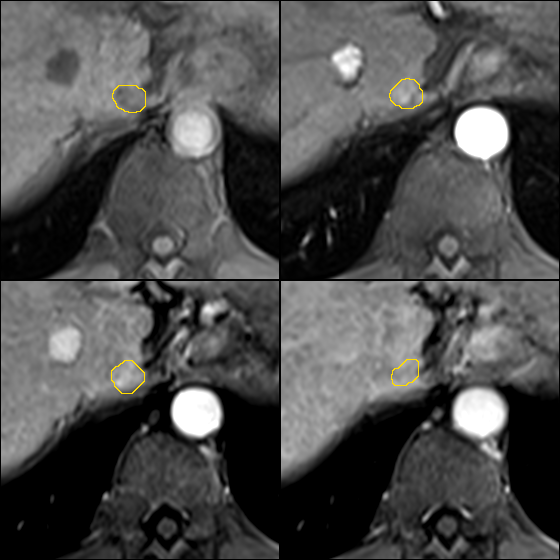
Hepatic MRI with gadolinium, a panel of four enlarged axial views of the same region.
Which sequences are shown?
Tiles from left to right. Upper row: pre-contrast T1; arterial phase. Lower row: portal venous phase; delayed phase.
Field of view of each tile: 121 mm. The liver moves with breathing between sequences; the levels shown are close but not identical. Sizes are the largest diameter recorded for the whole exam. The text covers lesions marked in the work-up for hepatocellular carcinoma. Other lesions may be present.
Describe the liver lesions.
This image shows a lesion of 17 mm in segment I. It can be seen on pre-contrast T1. It enhances more than the liver in the arterial phase. It stays brighter than the liver in the portal venous phase (no washout). It is about isointense to the liver in the delayed phase and has an enhancing capsule. The radiologist also recorded washout in the delayed phase, which is at most subtle on these views.
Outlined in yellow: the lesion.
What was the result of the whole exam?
17 mm lesion in segment I. LI-RADS LR-5. Diagnosed as hepatocellular carcinoma on imaging.